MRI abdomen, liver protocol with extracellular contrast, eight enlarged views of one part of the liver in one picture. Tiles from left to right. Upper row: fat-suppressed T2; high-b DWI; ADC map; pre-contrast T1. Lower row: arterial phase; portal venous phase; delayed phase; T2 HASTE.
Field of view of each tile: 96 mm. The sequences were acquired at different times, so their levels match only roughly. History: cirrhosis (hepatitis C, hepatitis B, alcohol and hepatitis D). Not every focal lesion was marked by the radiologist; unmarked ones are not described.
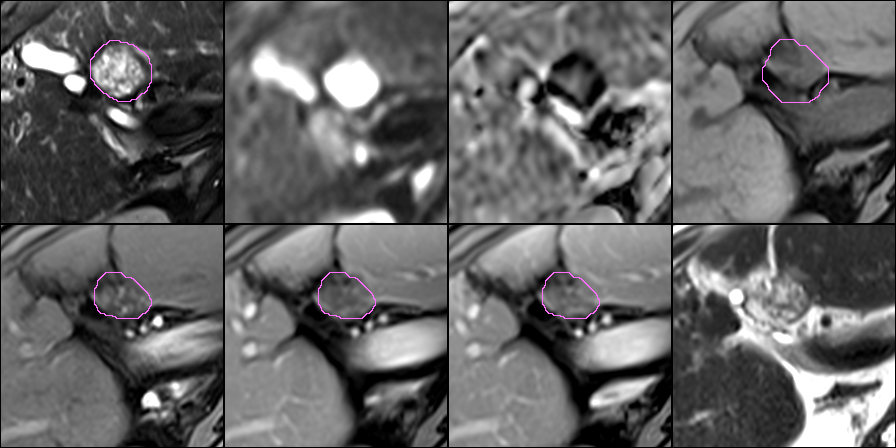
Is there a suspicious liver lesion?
This image shows an observation of 26 mm in segment 3. It is hyperintense on T2. It has low signal on pre-contrast T1. It is darker than the liver in the arterial phase. It washes out in the portal venous phase. It shows washout in the delayed phase. An enhancing capsule was recorded for this lesion. Arterial phase hyperenhancement was recorded for this lesion but is not obvious on these views. It is cut away from its widest part on these views.
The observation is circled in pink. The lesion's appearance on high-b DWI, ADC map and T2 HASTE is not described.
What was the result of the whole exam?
Observation of 26 mm in segment 3. LI-RADS LR-5. Tissue diagnosis: poorly differentiated HCC.